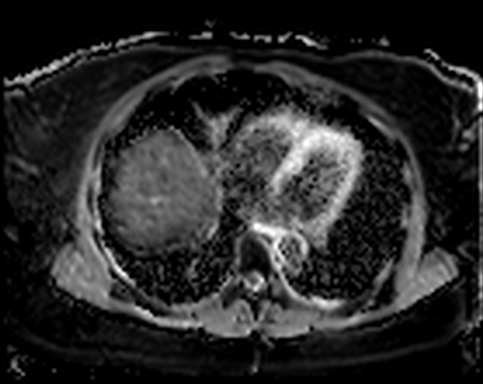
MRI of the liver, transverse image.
Apparent diffusion coefficient map.
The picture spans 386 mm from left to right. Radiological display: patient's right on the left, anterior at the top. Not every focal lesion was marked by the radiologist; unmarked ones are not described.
Conclusion: This patient had no HCC. Background: cirrhosis.